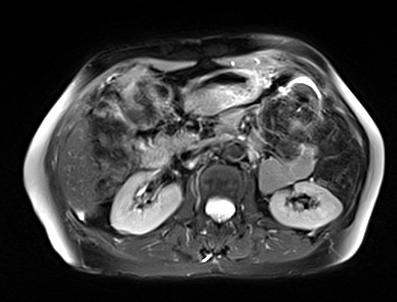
Hepatic MRI, axial image.
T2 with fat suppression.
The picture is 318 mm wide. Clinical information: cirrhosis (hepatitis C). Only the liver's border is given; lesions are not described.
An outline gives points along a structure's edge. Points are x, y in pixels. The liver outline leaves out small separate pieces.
The outline of the liver runs through (85, 118) (87, 118) (91, 131) (91, 153) (93, 155) (91, 175) (93, 177) (94, 191) (90, 202) (85, 205) (80, 205) (75, 203) (66, 192) (62, 174) (60, 172) (60, 159) (71, 130).